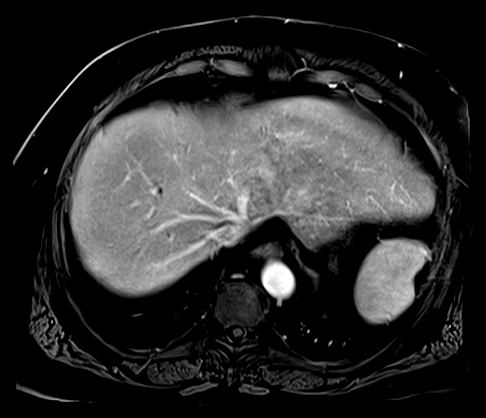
MRI abdomen, liver protocol, axial slice.
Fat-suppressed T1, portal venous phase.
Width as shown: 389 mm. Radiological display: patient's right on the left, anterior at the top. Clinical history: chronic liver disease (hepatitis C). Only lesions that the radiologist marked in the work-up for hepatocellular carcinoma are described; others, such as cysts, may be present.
No hepatocellular carcinoma was diagnosed in this patient.
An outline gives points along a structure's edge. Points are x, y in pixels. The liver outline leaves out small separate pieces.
The liver's border passes through 289,101 324,101 339,107 349,108 364,117 377,129 383,132 429,179 433,194 431,207 423,214 411,218 361,218 338,230 330,239 317,247 308,245 307,242 298,235 293,225 281,212 277,212 259,223 255,223 246,217 227,218 206,233 208,239 217,248 216,250 185,269 166,284 148,291 122,290 106,282 92,269 84,257 80,241 78,239 77,229 75,227 75,199 77,197 78,184 80,182 86,160 98,139 110,127 133,114 151,108 193,108 211,113 240,113 255,108 265,107 267,105 275,105.